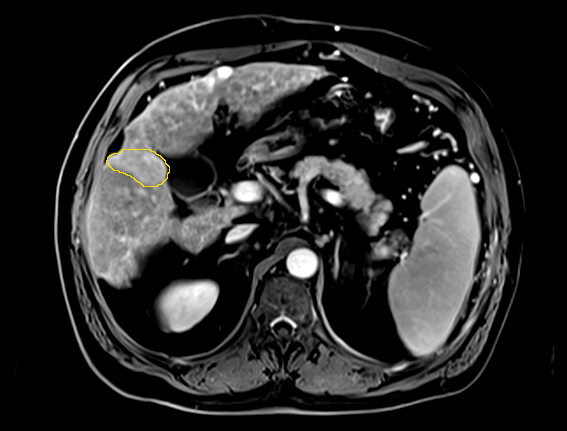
MRI of the liver, axial slice.
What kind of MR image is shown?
Delayed phase T1 with fat suppression.
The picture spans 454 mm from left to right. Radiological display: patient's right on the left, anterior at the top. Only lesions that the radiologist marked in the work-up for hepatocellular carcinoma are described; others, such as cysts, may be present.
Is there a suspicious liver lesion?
A lesion of 48 mm in segment 5 is seen. It is brighter than the liver in the delayed phase. The radiologist also recorded an enhancing capsule in the delayed phase. Washout in the delayed phase was recorded for this lesion but is not obvious on this image.
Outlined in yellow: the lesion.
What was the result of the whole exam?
With all sequences, the radiologist's category is LI-RADS LR-5. Biopsy: well differentiated hepatocellular carcinoma.